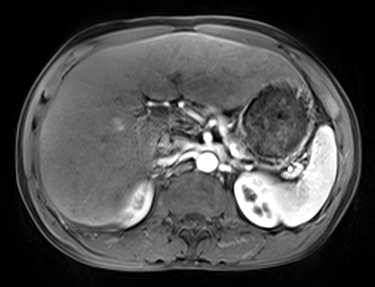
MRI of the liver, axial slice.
Arterial phase T1 with fat suppression.
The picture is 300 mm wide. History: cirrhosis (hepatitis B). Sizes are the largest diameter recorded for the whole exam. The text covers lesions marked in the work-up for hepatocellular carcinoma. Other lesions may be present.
Description: A 14 mm segment V nodule is seen. It enhances more than the liver in the arterial phase.
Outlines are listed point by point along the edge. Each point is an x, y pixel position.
The outline of the nodule runs through 114,117 119,117 123,124 123,128 120,131 116,131 111,126 111,119.